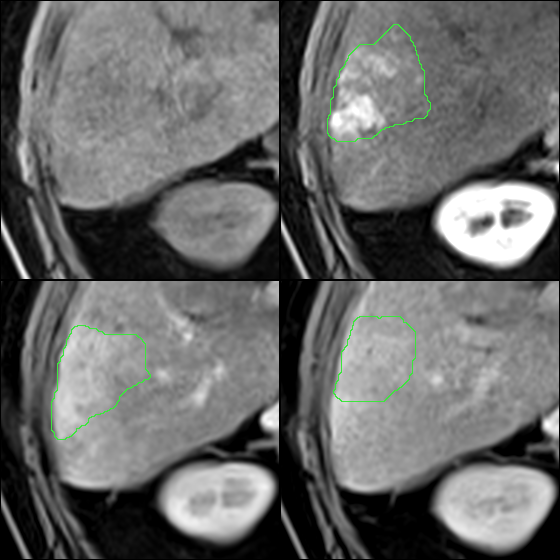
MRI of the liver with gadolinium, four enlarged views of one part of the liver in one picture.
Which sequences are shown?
Tiles from left to right. Upper row: pre-contrast T1; arterial phase. Lower row: portal venous phase; delayed phase.
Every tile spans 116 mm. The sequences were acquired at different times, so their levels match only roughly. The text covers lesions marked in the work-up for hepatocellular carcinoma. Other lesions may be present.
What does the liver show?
This image shows a lesion of 63 mm in segments 5, 6, 7 and 8. It shows arterial phase hyperenhancement. It remains hyperintense to the liver in the portal venous phase without washout and shows no capsule. It shows no washout in the delayed phase. It has no correlate on pre-contrast T1.
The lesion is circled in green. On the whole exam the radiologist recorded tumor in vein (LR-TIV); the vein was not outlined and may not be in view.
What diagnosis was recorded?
Lesion of 63 mm in segments 5, 6, 7 and 8. Further features on the exam: mosaic architecture. Tissue diagnosis: HCC.